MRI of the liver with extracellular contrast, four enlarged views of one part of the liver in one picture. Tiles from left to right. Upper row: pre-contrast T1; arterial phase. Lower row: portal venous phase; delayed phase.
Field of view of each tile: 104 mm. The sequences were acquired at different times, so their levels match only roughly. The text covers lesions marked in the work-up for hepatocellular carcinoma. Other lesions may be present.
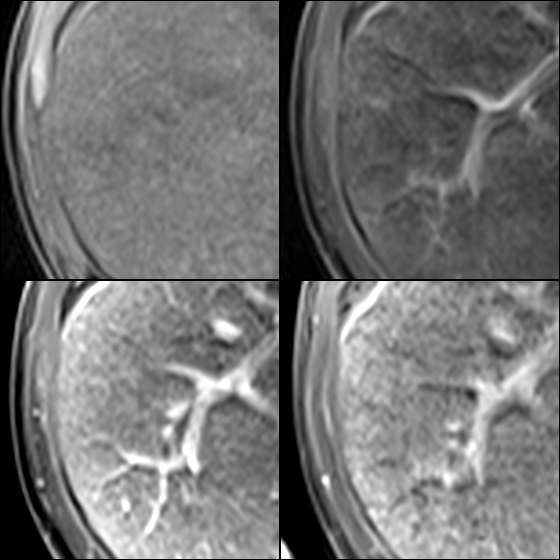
Impression: No hepatocellular carcinoma was diagnosed in this patient. Known cirrhosis.